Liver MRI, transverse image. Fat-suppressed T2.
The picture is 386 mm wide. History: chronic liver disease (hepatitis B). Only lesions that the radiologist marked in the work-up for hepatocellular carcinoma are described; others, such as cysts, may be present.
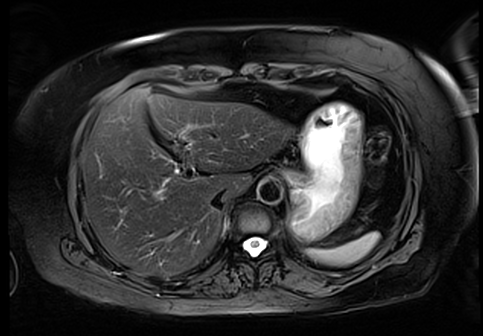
Impression: This patient had no HCC.
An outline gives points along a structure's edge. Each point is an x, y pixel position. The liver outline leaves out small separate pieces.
The outline of the liver runs through 146,87 150,87 150,92 156,95 185,102 243,102 281,125 293,129 281,146 270,152 255,165 236,172 211,172 188,155 178,140 166,136 146,109 147,131 150,142 161,153 175,161 178,165 179,174 185,180 249,174 252,182 228,199 221,199 225,190 210,198 208,206 220,214 219,234 213,247 199,263 183,271 169,274 144,274 113,258 87,217 84,203 84,158 98,121 121,98 135,89.